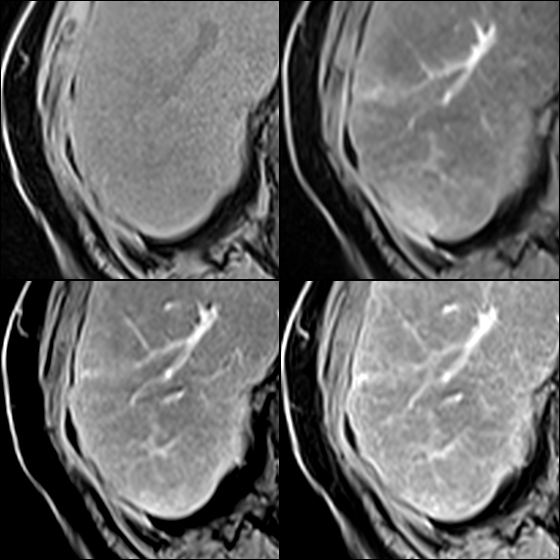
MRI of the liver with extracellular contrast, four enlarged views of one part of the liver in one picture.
Tiles from left to right. Upper row: pre-contrast T1; arterial phase. Lower row: portal venous phase; delayed phase.
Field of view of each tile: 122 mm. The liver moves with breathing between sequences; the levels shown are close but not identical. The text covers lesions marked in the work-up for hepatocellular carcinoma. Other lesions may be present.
IMPRESSION: This patient had no HCC. Known cirrhosis.